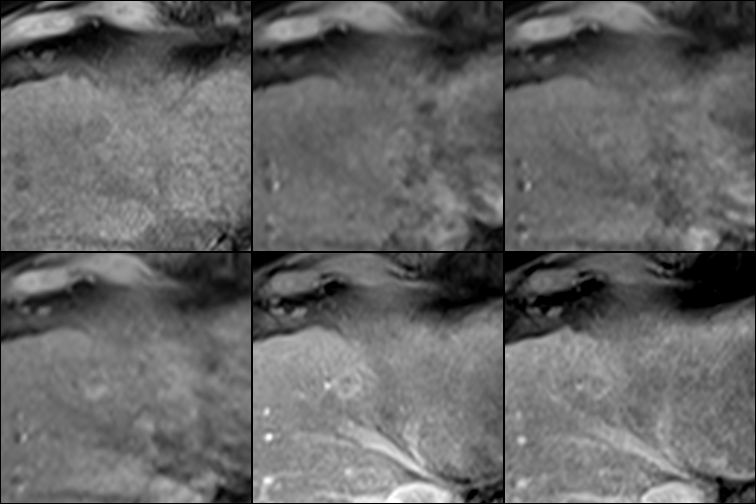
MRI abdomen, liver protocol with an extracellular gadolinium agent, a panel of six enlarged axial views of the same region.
Tiles from left to right. Upper row: pre-contrast T1; arterial phase, first of three in one breath-hold; arterial phase, second of three in one breath-hold. Lower row: third of three arterial acquisitions; portal venous phase; delayed phase.
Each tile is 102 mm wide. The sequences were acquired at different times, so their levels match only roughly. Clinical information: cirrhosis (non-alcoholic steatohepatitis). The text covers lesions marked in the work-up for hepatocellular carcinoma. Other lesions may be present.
Findings: A lesion of 12 mm in segment IV is seen. It is hypointense on pre-contrast T1. It shows arterial phase hyperenhancement. It is about isointense to the liver in the portal venous phase and is bordered by an enhancing capsule. It is about isointense to the liver in the delayed phase. The radiologist also recorded washout, which is at most subtle on these views.
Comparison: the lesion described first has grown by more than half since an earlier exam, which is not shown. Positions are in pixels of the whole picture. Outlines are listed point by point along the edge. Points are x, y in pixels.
Outline of the lesion on the third arterial phase tile: (91, 369) (101, 369) (107, 378) (107, 386) (98, 397) (89, 397) (82, 387) (82, 377). On the delayed phase tile, the outline of the lesion runs through (597, 371) (606, 371) (610, 377) (609, 390) (600, 396) (594, 396) (587, 383).
IMPRESSION: Lesion of 12 mm in segment IV. Major features: arterial phase hyperenhancement, washout, an enhancing capsule and threshold growth. LR-5 (definitely HCC). HCC by imaging criteria.